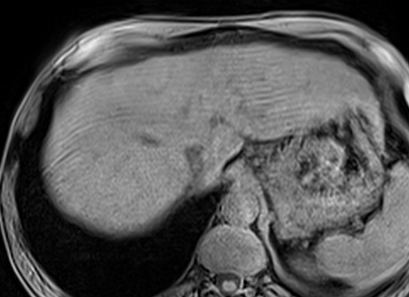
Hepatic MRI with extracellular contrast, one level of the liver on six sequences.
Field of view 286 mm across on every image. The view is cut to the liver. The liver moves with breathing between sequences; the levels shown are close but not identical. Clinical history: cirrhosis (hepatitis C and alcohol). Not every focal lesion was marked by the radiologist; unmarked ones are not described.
(1/6) Fat-suppressed T1 before contrast. The 17 mm lesion in segment 8 has no correlate on pre-contrast T1.
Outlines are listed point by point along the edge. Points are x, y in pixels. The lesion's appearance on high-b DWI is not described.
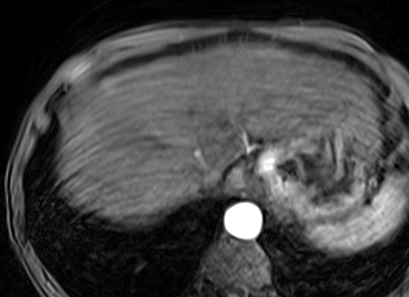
(2/6) T1 fat-sat after contrast, arterial phase. The lesion is hyperenhancing in the arterial phase. The outline of the lesion runs through (107, 78) (110, 78) (113, 81) (114, 91) (111, 96) (109, 96) (108, 91) (103, 86) (103, 81).
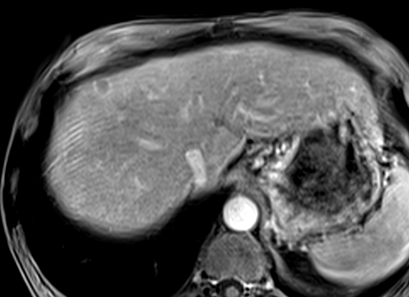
(3/6) Portal venous phase T1 with fat suppression. The lesion shows washout in the portal venous phase and has an enhancing capsule. The outline of the lesion runs through (102, 78) (106, 78) (110, 82) (109, 92) (103, 96) (98, 94) (94, 87) (96, 80).
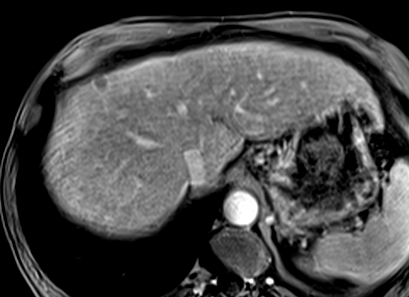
(4/6) T1 fat-sat after contrast, delayed phase. The lesion washes out in the delayed phase. Outline of the lesion: (97, 74) (106, 76) (106, 83) (109, 86) (106, 93) (97, 92) (91, 86) (92, 80).
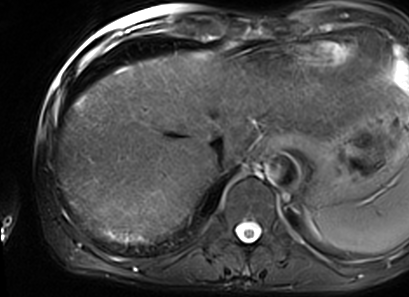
(5/6) T2 with fat suppression. The lesion is not visible on T2.
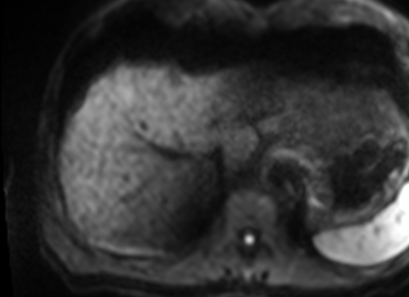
(6/6) Diffusion-weighted, high b-value (b = 800).
Major features: arterial phase hyperenhancement, washout and an enhancing capsule. LR-5 (definitely HCC). HCC by imaging criteria.